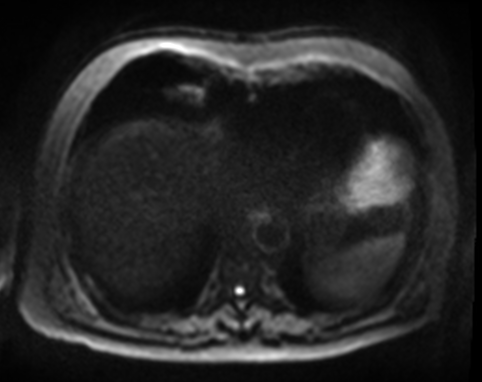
MRI of the liver, DWI at high b-value, b600, seven axial slices through the liver from superior to inferior.
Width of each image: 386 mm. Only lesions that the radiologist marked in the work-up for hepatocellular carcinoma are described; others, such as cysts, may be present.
(1/7)
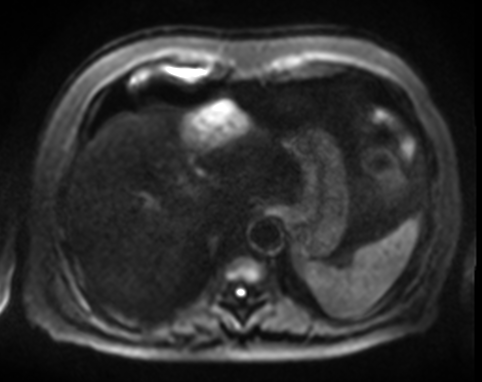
(2/7) A lesion of 62 mm in segments 2 and 3 is markedly hyperintense on high b-value diffusion.
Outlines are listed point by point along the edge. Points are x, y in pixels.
The outline of the lesion runs through (219, 99) (231, 99) (246, 114) (248, 122) (246, 133) (236, 139) (226, 141) (214, 150) (203, 154) (191, 150) (180, 135) (180, 121) (189, 112).
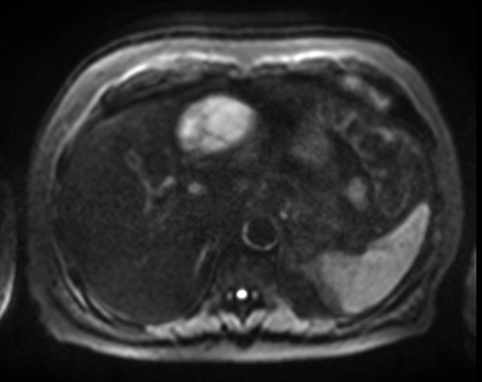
(3/7) The lesion is seen again. Outline of the lesion: (210, 95) (225, 95) (238, 99) (255, 110) (253, 129) (246, 140) (225, 152) (198, 154) (184, 150) (176, 136) (176, 123) (186, 108).
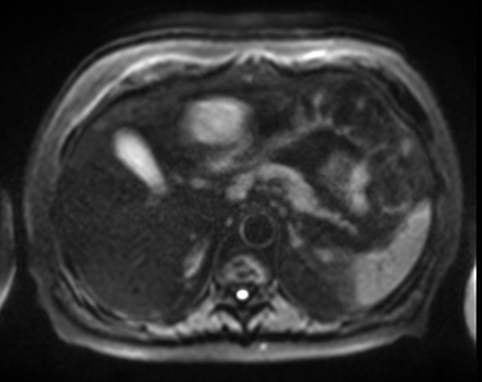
(4/7) The lesion is seen again. Outline of the lesion: (210, 97) (235, 99) (250, 107) (250, 119) (242, 135) (237, 141) (231, 144) (206, 144) (204, 142) (187, 144) (183, 142) (182, 125) (185, 111) (196, 101).
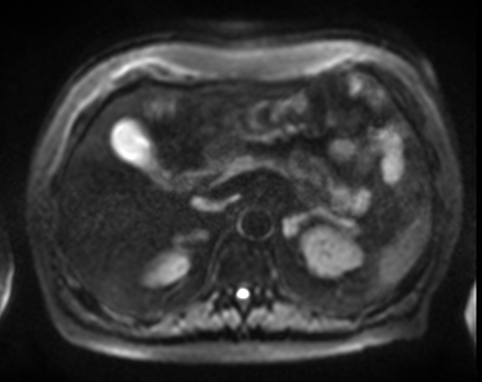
(5/7)
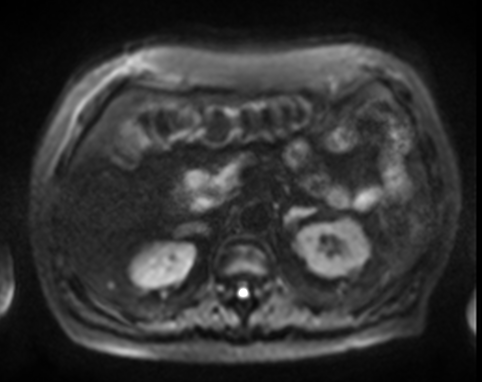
(6/7)
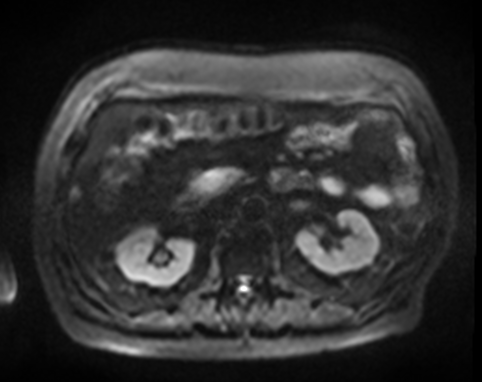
(7/7)
Summary: One lesion marked on this exam: 62 mm lesion in segments 2 and 3, LR-5, HCC by imaging. Recorded pattern: single tumor; Barcelona criteria: early stage. The liver is cirrhotic. Background liver as recorded for the exam: mild cirrhotic distortion and varices as a sign of portal hypertension.